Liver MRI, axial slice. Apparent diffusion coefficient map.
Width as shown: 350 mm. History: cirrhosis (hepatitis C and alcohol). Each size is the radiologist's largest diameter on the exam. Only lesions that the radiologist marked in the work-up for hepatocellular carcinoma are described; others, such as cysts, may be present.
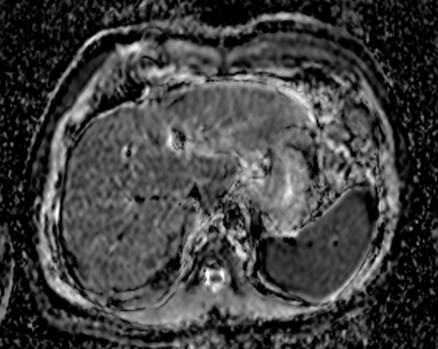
Reading: 32 mm segment VII lesion. It can be seen on the ADC map.
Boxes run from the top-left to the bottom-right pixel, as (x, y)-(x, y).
The lesion lies within (170, 199)-(197, 232).
IMPRESSION: Reading of the full exam: LR-5, definitely HCC. Tissue diagnosis: moderately differentiated HCC.